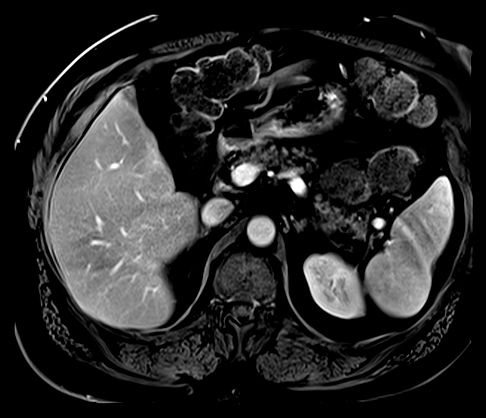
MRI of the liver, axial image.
Portal venous phase T1 with fat suppression.
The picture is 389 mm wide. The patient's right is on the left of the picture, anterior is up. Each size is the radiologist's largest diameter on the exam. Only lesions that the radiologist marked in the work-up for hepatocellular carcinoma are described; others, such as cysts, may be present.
Conclusion: No hepatocellular carcinoma was diagnosed in this patient. No cirrhosis was recorded.
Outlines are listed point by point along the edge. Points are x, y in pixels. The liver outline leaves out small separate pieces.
The liver's border passes through (132, 86) (135, 113) (140, 119) (140, 122) (151, 133) (159, 156) (168, 166) (171, 190) (174, 193) (188, 194) (193, 199) (196, 206) (196, 232) (193, 238) (177, 257) (167, 261) (160, 268) (162, 278) (171, 299) (171, 310) (166, 318) (160, 319) (151, 324) (119, 324) (117, 322) (103, 319) (87, 309) (75, 294) (74, 288) (71, 284) (71, 279) (56, 254) (52, 236) (53, 202) (60, 177) (86, 141) (92, 127) (106, 112) (115, 98) (123, 90) (129, 89). Another part of it: (307, 61) (310, 61) (297, 70) (282, 76) (277, 76) (264, 85) (259, 84) (259, 82) (265, 77) (286, 65).